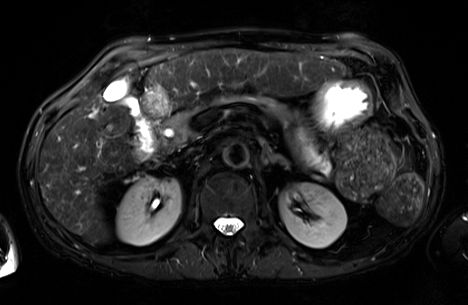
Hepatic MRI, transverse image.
T2 with fat suppression.
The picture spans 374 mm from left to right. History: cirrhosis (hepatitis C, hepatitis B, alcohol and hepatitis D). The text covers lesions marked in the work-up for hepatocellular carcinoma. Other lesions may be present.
FINDINGS: A nodule of 26 mm in segment 3 is seen. It has high signal on T2.
Impression: With all sequences, the radiologist's category is LI-RADS category LR-5 (definitely HCC). Biopsy showed poorly differentiated hepatocellular carcinoma.